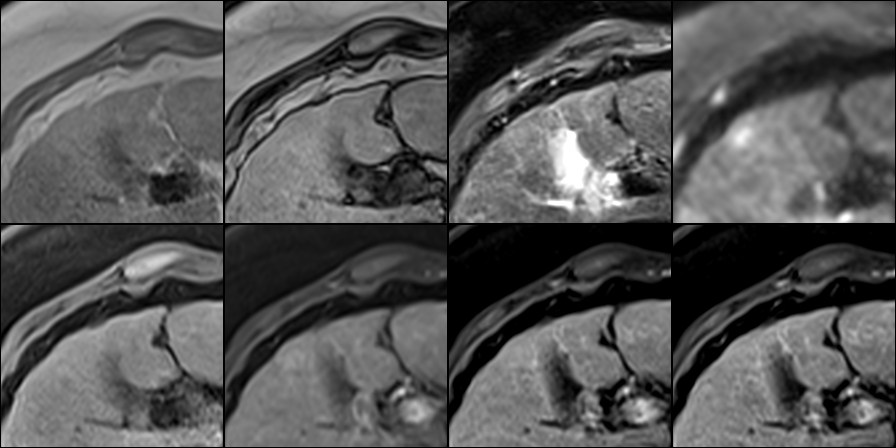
MRI of the liver with an extracellular gadolinium agent, eight enlarged views of one part of the liver in one picture.
Tiles from left to right. Upper row: in-phase T1; opposed-phase T1; fat-suppressed T2; high-b DWI. Lower row: pre-contrast T1; arterial phase; portal venous phase; delayed phase.
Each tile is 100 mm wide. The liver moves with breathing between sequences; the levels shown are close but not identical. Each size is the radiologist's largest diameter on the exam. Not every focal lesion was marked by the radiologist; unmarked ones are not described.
Findings: This image shows a lesion of 13 mm in segment V. It is slightly brighter than the liver on T2. It is brighter than the liver on high b-value diffusion. It is hyperenhancing in the arterial phase. It cannot be told from the liver on pre-contrast T1, in the portal venous phase or in the delayed phase.
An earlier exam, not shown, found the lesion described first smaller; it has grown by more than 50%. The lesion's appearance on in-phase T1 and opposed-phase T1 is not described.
Conclusion: 13 mm lesion in segment V. LR-4, probably HCC. The major features alone would give LR-5; the radiologist chose one step lower. Biopsy: well differentiated hepatocellular carcinoma.